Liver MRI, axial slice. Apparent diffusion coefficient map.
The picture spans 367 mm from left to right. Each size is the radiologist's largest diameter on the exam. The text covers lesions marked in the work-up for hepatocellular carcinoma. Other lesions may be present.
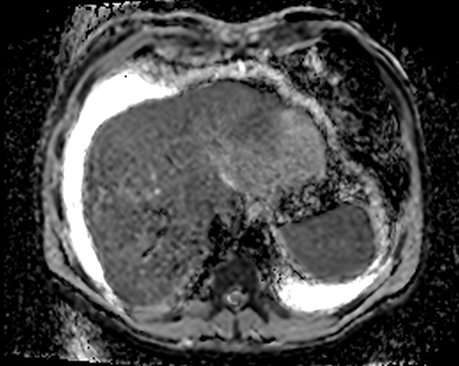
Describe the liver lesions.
There is a 2.8 cm nodule in segment VIII. It is visible on the ADC map. This slice passes off its center.
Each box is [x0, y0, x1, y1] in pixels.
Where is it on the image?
Bounding box of the nodule: [196, 201, 212, 220].
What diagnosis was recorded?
Reading of the full exam: LR-5, definitely HCC. Biopsy showed hepatocellular carcinoma.